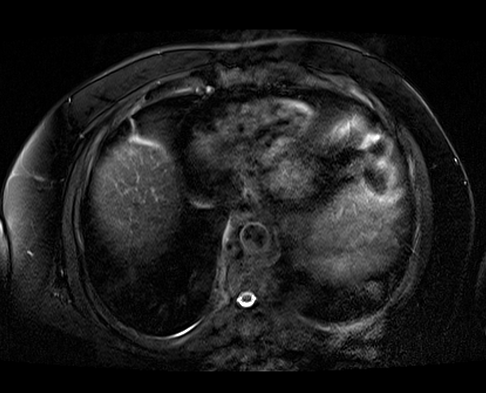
MRI of the liver, fat-suppressed T2, series of seven axial images through the liver, cranial to caudal.
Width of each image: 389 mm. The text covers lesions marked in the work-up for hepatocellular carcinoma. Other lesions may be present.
Image 1 of 7
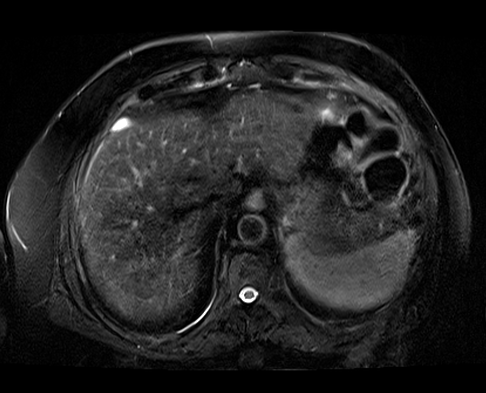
Image 2 of 7
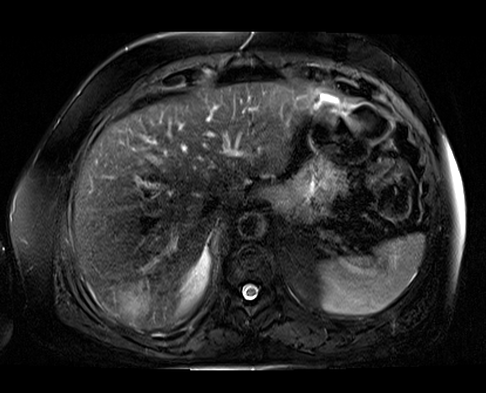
Image 3 of 7: A 50 mm observation in segments 6 and 7 is slightly brighter than the liver on T2.
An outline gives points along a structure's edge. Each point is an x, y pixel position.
Outline of the observation in segments 6 and 7: 129,285 136,286 145,294 149,307 149,310 146,314 139,317 126,317 122,315 117,309 117,295 119,290.
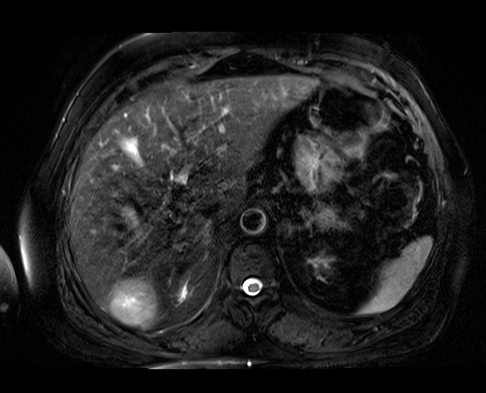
Image 4 of 7: The observation in segments 6 and 7 is seen again. The outline of the observation in segments 6 and 7 runs through 128,279 143,281 152,290 156,303 154,325 142,327 124,323 114,317 113,311 110,308 110,301 115,287 120,281.
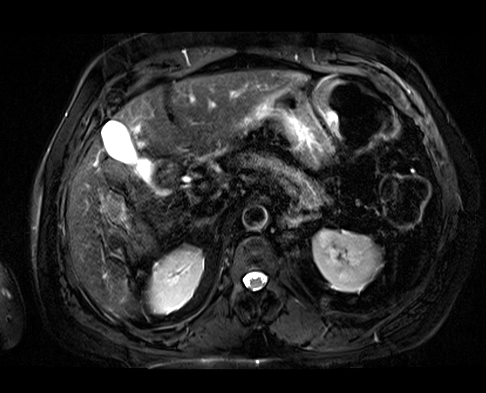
Image 5 of 7
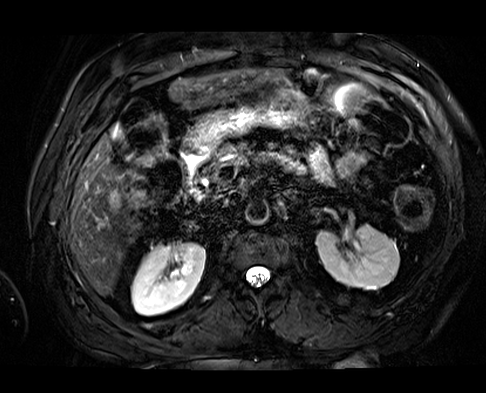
Image 6 of 7
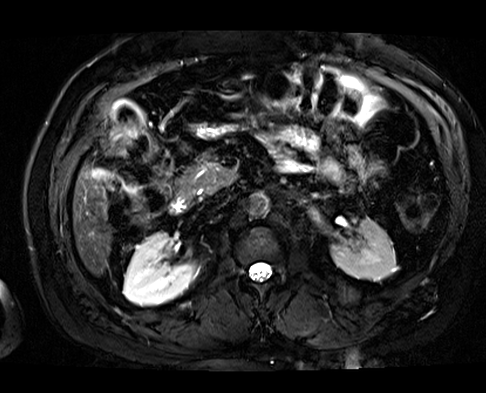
Image 7 of 7
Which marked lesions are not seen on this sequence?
The observation of 14 mm in segment 1 cannot be told from the liver on T2.
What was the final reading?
Marked on the whole exam (two): 50 mm observation in segments 6 and 7, LR-5, HCC by imaging; 14 mm segment 1 observation, LR-5, HCC by imaging. Recorded pattern: single tumor with satellite nodules; Barcelona criteria: beyond early stage. Known cirrhosis. The radiologist recorded mild cirrhotic distortion.